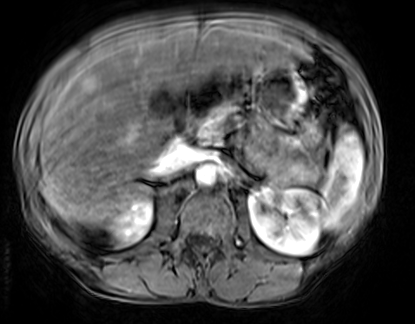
Liver MRI, axial image.
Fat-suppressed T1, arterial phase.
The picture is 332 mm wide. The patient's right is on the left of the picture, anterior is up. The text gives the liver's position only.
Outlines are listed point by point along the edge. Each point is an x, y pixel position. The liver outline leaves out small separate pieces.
Liver outline: 209,32 227,32 253,36 263,41 291,48 284,58 280,60 267,57 251,65 223,65 206,78 188,87 171,87 168,85 160,85 156,87 148,98 148,110 157,120 168,121 171,126 161,139 158,152 152,161 131,174 130,182 133,190 128,198 119,207 101,217 87,218 75,216 69,213 57,200 47,178 47,145 49,134 53,125 56,109 63,99 80,78 103,59 127,53 129,51 163,44 187,35 190,35 188,42 188,56 191,57 198,48 202,38.